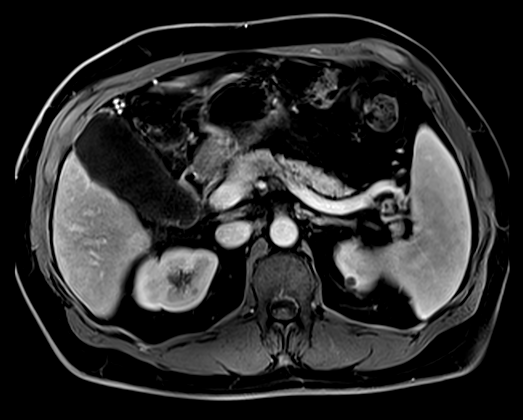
MRI abdomen, liver protocol, axial slice.
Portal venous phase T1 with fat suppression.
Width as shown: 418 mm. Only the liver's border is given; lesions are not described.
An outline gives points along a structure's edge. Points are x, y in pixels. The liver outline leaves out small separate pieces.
The liver's border passes through 72,153 78,167 84,175 97,186 100,186 114,197 121,200 134,220 142,226 147,235 147,244 126,263 123,269 120,288 118,290 115,303 108,310 102,313 85,305 66,281 61,271 55,247 55,215 58,204 58,194 60,192 61,179 63,177 63,170 66,161.